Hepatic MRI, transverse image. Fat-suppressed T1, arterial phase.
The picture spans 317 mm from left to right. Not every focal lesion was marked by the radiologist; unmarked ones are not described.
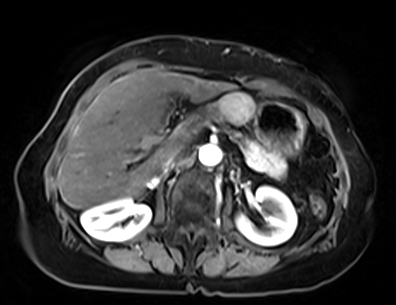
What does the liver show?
This image shows a 32 mm lesion in the liver. It shows arterial phase hyperenhancement.